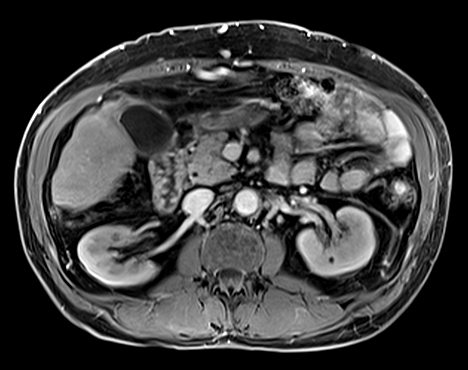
Hepatic MRI, axial image.
Portal venous phase T1 with fat suppression.
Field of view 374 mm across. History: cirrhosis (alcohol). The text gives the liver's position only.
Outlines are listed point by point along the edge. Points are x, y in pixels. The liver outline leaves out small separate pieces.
Liver outline: 126,95 136,101 129,102 120,110 117,117 117,123 119,128 128,138 132,147 132,159 129,165 111,187 98,199 82,206 71,206 65,205 61,202 56,202 54,200 54,178 62,163 65,149 71,142 78,124 83,118 94,117 108,105 114,105.